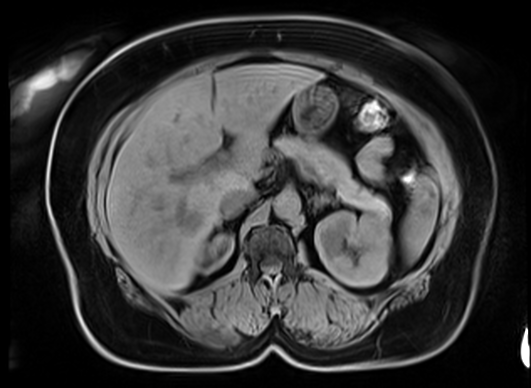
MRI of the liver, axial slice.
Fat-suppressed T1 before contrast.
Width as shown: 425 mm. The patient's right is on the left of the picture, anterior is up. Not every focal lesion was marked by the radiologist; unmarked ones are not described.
There is a lesion of 3.0 cm in segment 7. It is hypointense on pre-contrast T1. This slice passes off its center. With all sequences, the radiologist's category is LI-RADS LR-5. Biopsy: well differentiated hepatocellular carcinoma.